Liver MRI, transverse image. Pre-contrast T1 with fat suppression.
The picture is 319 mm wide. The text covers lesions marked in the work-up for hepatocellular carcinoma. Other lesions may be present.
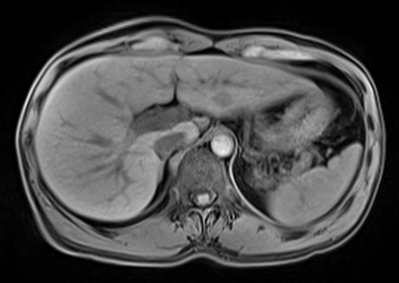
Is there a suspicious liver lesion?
This image shows an observation of 1.8 cm in segment 3. It is hypointense on pre-contrast T1.